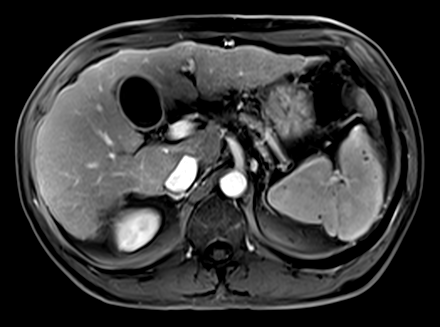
MRI abdomen, liver protocol, transverse image.
Portal venous phase T1 with fat suppression.
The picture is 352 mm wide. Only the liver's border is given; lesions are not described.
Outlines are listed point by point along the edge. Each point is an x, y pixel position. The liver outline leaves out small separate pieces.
The outline of the liver runs through 195,47 253,47 264,52 314,55 316,57 321,55 321,59 320,64 309,73 296,74 276,81 267,81 246,91 220,96 214,101 190,105 168,103 145,78 138,74 126,76 118,86 118,107 120,113 131,124 135,124 143,131 148,142 164,143 173,139 185,139 200,132 214,132 217,134 219,148 209,166 181,194 168,197 150,194 133,197 113,212 89,239 72,237 52,217 47,208 39,179 39,134 54,102 59,99 64,89 78,75 105,55 131,50. Another part of it: 361,91 364,91 369,100 374,104 375,118 373,120 368,121 361,113 359,108 359,93.